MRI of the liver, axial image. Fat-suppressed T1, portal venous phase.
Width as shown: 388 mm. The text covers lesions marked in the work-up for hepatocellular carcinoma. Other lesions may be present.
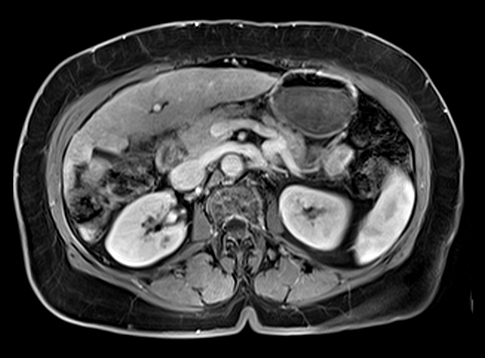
This image shows a 30 mm segment 5 lesion. It is darker than the liver in the portal venous phase. This slice passes off its center.
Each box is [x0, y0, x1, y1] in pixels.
Position of the lesion: [81, 160, 106, 182]. On the whole exam it was read as LR-5, definitely HCC. Biopsy: well differentiated hepatocellular carcinoma.